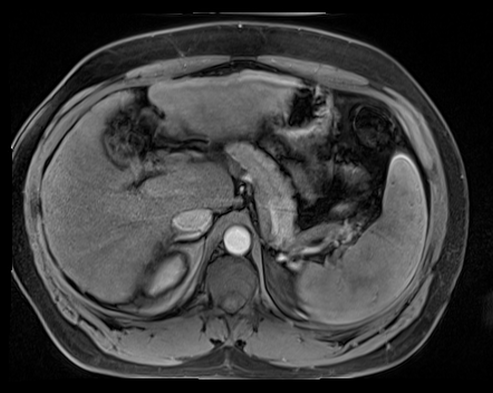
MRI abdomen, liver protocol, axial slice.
T1 fat-sat after contrast, arterial phase.
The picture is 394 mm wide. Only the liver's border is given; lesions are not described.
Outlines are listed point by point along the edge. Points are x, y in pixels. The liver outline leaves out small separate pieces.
Liver outline: (88, 122) (98, 123) (106, 152) (117, 172) (124, 180) (129, 182) (141, 180) (145, 176) (158, 172) (177, 162) (212, 160) (220, 164) (225, 169) (230, 182) (231, 193) (226, 207) (220, 211) (206, 213) (194, 218) (175, 230) (144, 263) (126, 293) (119, 297) (111, 297) (96, 293) (75, 277) (61, 262) (47, 225) (46, 176) (48, 166) (76, 125). Another part of it: (230, 70) (254, 70) (271, 74) (281, 79) (288, 86) (290, 91) (268, 112) (264, 113) (248, 130) (234, 134) (183, 133) (169, 127) (156, 117) (146, 113) (137, 105) (137, 100) (154, 82) (226, 72).